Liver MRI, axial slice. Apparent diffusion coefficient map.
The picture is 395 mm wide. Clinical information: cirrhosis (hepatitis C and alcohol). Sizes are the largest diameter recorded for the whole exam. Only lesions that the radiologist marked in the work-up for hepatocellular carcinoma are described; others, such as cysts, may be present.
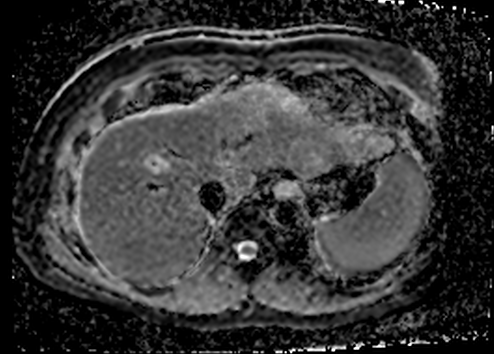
There is a 3.7 cm observation in segment II. It is visible on the ADC map.
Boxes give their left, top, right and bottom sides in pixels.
Bounding box of the observation: left=288, top=142, right=328, bottom=173.